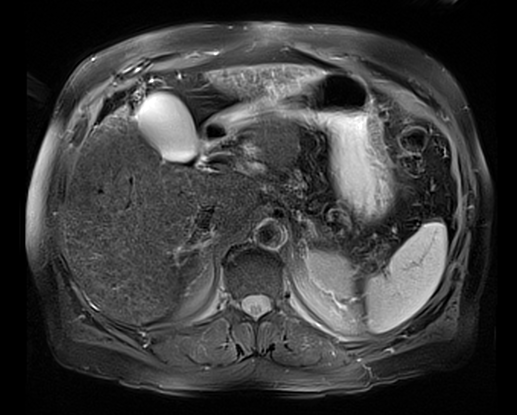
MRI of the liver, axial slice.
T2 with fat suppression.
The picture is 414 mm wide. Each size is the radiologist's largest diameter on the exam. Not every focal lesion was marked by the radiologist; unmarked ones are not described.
Findings: There is a 1.2 cm segment III lesion. It is mildly hyperintense on T2.
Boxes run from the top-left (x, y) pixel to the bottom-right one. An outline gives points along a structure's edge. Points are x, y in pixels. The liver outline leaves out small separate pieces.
Bounding box of the lesion: (263, 79) to (273, 87).
IMPRESSION: Reading of the full exam: LR-5 (definitely HCC). HCC by imaging criteria.
The liver's border passes through 126,104 129,104 128,118 135,135 143,145 152,151 162,168 176,166 189,174 204,177 234,175 246,178 254,193 253,206 247,218 232,231 220,229 217,223 218,210 214,206 203,205 198,210 190,225 190,238 184,243 179,243 169,249 161,269 163,284 169,293 167,305 160,314 143,319 141,317 123,316 105,307 95,298 80,279 69,252 66,236 69,205 83,154 103,121. A separate part of the liver in this plane: 270,66 300,67 302,69 310,70 314,75 307,80 286,84 276,90 257,97 251,97 234,92 226,84 211,76 214,72 223,72 225,70. A separate part of the liver in this plane: 271,123 288,123 292,126 295,132 294,153 289,162 281,162 272,159 267,155 264,146 260,142 260,133.